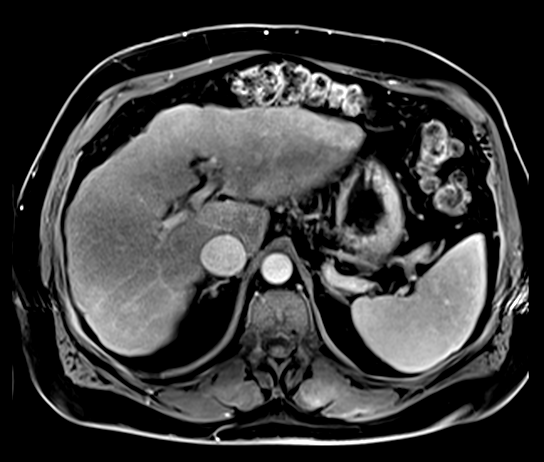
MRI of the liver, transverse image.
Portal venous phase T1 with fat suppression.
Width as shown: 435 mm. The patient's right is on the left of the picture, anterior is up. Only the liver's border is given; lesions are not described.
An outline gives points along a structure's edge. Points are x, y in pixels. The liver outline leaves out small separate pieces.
The outline of the liver runs through 178,106 207,111 210,108 220,111 301,111 335,123 349,124 357,128 360,136 335,167 321,179 298,192 276,197 232,194 227,191 225,167 214,152 192,157 185,164 185,168 195,182 167,202 160,219 160,230 173,232 210,205 233,203 264,212 266,222 263,235 256,246 249,248 234,229 219,229 210,234 197,249 195,258 195,265 202,276 187,291 172,331 158,345 141,352 133,352 109,343 77,296 69,249 70,211 82,187 99,168 111,161 129,143 145,134 156,116.